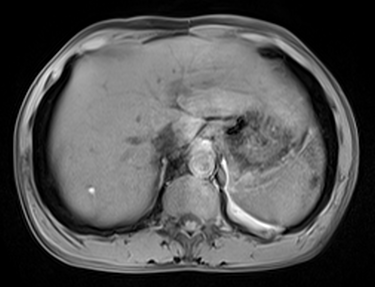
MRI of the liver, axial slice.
Pre-contrast T1 with fat suppression.
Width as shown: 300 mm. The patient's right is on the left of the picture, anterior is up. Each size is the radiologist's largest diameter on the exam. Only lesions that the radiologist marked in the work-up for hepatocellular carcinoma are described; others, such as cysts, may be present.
Reading: 10 mm nodule in segment 7. It is brighter than the liver on pre-contrast T1.
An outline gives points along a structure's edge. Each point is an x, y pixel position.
Outline of the nodule: 89,185 94,189 93,193 89,193 86,190 86,187.
Summary: Reading of the full exam: LR-5, definitely HCC. HCC by imaging criteria.